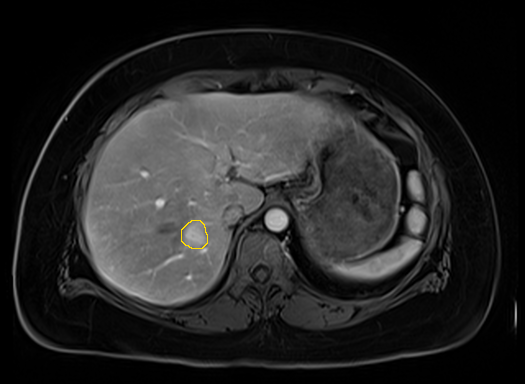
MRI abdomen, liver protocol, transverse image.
Fat-suppressed T1, arterial phase.
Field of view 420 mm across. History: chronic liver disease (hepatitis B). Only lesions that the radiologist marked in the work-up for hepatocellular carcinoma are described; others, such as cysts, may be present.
Reading: This image shows a 21 mm observation in segment 7. It is hyperenhancing in the arterial phase.
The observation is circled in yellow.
Summary: On the whole exam it was read as LI-RADS category LR-5 (definitely HCC). Biopsy showed well differentiated hepatocellular carcinoma.